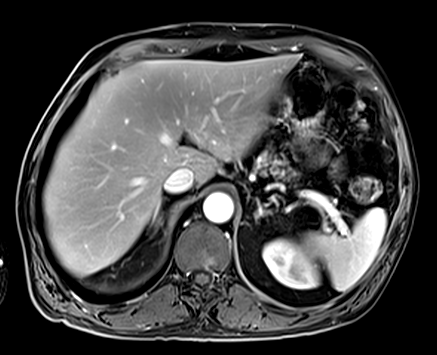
MRI abdomen, liver protocol, axial slice.
Fat-suppressed T1, portal venous phase.
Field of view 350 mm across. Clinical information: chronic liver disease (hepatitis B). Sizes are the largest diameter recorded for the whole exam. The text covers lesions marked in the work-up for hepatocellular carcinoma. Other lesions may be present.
IMPRESSION: This patient had no HCC.
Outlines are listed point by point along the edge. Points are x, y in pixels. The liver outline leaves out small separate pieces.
Liver outline: 294,54 301,56 284,70 285,75 270,96 257,129 248,138 241,151 231,157 229,155 225,158 221,154 203,148 187,131 185,131 177,139 175,146 177,148 192,149 214,160 217,163 217,169 211,176 202,184 196,186 195,172 187,166 182,166 162,186 150,215 129,245 120,254 108,263 85,272 74,271 65,263 59,254 53,233 46,217 47,179 62,145 80,118 92,94 97,89 117,72 137,63 252,62 254,60 279,59 281,57 292,56.